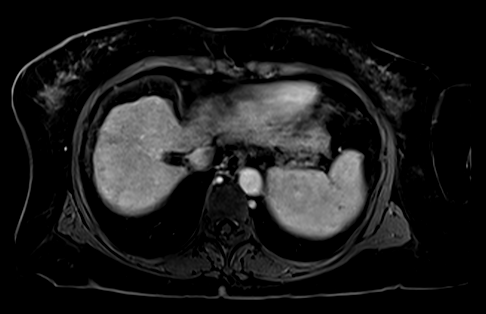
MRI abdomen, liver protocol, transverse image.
Portal venous phase T1 with fat suppression.
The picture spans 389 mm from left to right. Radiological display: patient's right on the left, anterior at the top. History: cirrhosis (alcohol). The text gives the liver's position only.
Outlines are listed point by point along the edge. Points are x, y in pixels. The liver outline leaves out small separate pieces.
The outline of the liver runs through (210, 95) (224, 95) (303, 114) (330, 134) (331, 138) (328, 142) (329, 156) (324, 151) (319, 150) (299, 149) (288, 152) (283, 150) (279, 144) (267, 146) (265, 144) (251, 144) (246, 140) (236, 140) (218, 146) (216, 140) (230, 133) (229, 131) (222, 131) (211, 139) (214, 153) (211, 163) (205, 171) (193, 168) (184, 153) (166, 152) (162, 154) (162, 159) (167, 164) (183, 167) (186, 172) (166, 193) (159, 205) (140, 212) (118, 212) (111, 209) (99, 193) (96, 171) (96, 147) (109, 113) (119, 105) (132, 104) (142, 98) (159, 98) (171, 103) (172, 114) (176, 120) (181, 121) (190, 115) (191, 105) (197, 98).